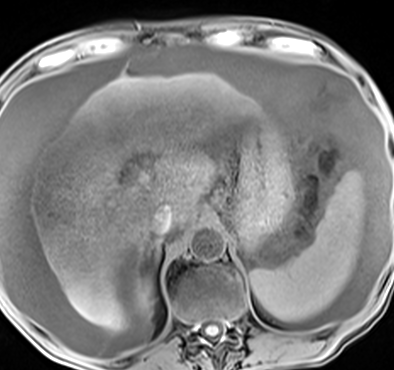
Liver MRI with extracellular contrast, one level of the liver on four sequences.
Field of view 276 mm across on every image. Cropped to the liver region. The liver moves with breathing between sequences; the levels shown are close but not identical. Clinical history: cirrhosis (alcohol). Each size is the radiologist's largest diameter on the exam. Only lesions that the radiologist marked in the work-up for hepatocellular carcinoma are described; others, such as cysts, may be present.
Image 1 of 4: Pre-contrast T1 with fat suppression.
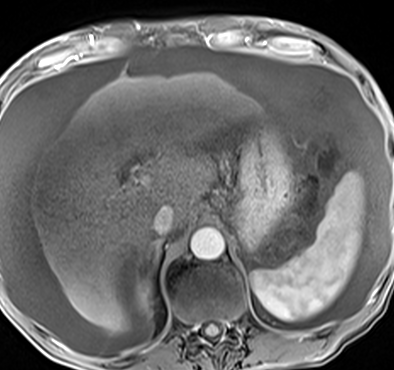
Image 2 of 4: T1 fat-sat after contrast, arterial phase.
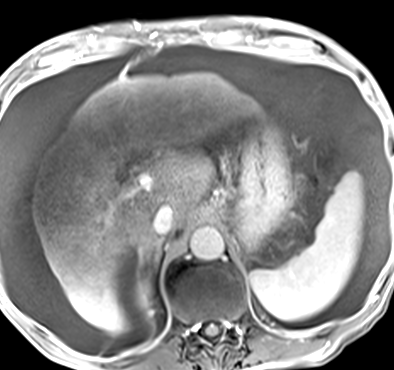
Image 3 of 4: T1 fat-sat after contrast, portal venous phase.
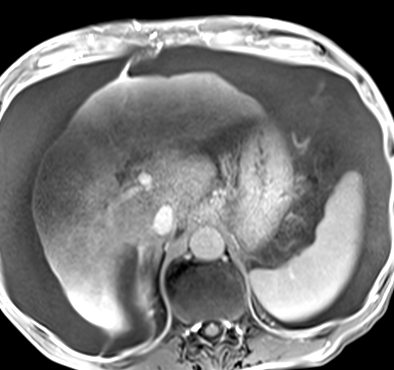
Image 4 of 4: Delayed phase T1 with fat suppression.
Summary: This patient had no HCC.